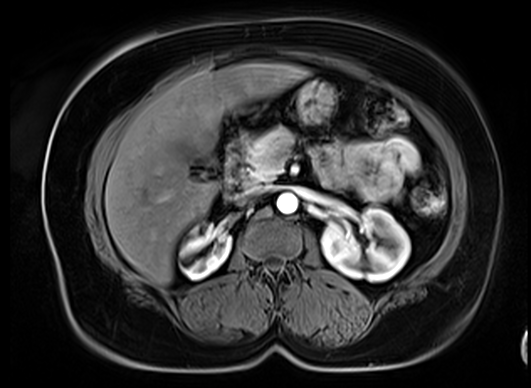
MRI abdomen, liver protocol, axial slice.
Fat-suppressed T1, arterial phase.
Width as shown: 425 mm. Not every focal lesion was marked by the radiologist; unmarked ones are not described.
- Findings: A 30 mm observation in segment VII is seen. It enhances more than the liver in the arterial phase. This slice passes off its center.
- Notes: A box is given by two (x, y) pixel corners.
- Position: Position of the observation: (192, 197)-(207, 216).
- Impression: Reading of the full exam: LI-RADS category LR-5 (definitely HCC). Biopsy: well differentiated hepatocellular carcinoma.